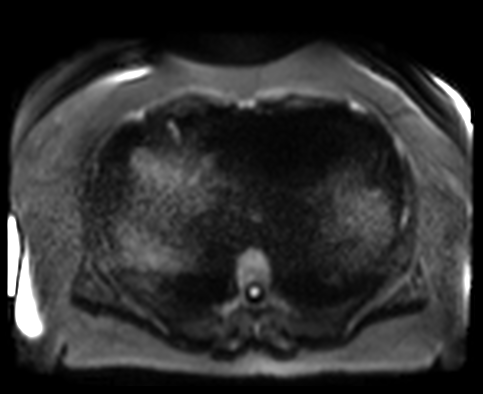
MRI of the liver, transverse image.
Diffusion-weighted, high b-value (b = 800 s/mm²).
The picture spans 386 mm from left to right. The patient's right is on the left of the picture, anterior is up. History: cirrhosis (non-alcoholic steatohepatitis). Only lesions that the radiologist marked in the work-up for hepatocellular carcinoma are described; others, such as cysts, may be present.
No HCC was found on this exam.